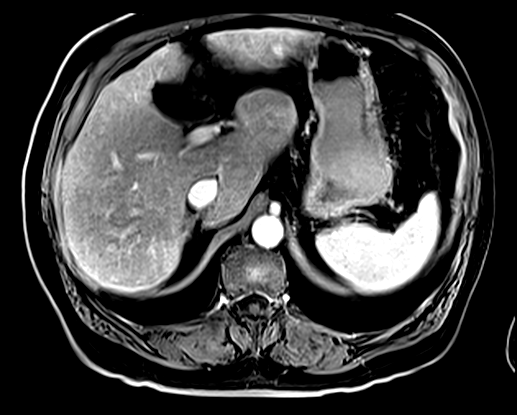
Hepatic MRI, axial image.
Fat-suppressed T1, delayed phase.
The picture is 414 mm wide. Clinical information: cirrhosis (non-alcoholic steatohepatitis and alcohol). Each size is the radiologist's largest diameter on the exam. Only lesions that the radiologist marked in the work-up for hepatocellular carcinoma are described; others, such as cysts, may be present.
1.2 cm lesion in segment 3. It is brighter than the liver in the delayed phase and shows no capsule. Washout in the delayed phase was recorded for this lesion but is not obvious on this image. With all sequences, the radiologist's category is LI-RADS LR-5. HCC by imaging criteria.